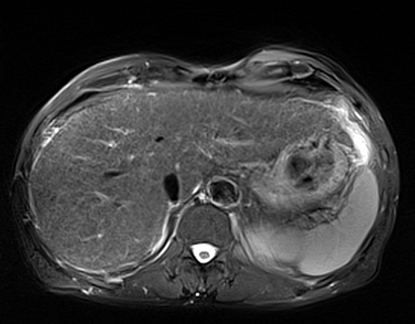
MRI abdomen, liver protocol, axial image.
T2 with fat suppression.
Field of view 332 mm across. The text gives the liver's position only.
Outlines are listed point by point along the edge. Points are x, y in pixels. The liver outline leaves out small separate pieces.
The outline of the liver runs through 124,91 237,92 251,97 295,97 298,100 307,103 314,103 329,109 338,118 352,144 350,146 347,145 329,134 327,136 317,138 311,137 309,139 289,143 283,146 272,157 260,160 242,161 230,168 214,163 210,166 210,169 207,172 201,172 201,180 183,201 179,199 178,175 172,172 160,179 160,186 169,201 166,205 168,210 163,221 160,236 146,251 130,260 116,265 108,265 100,268 76,267 66,261 53,248 42,230 33,196 33,172 42,151 53,141 63,125 71,117 103,97 111,94 119,94.